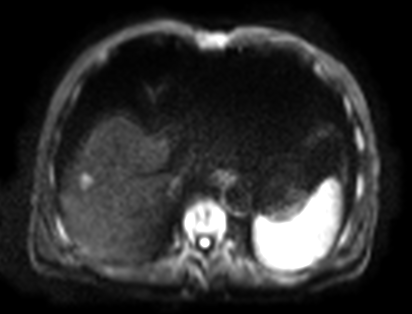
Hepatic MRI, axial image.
Diffusion-weighted, high b-value, b800.
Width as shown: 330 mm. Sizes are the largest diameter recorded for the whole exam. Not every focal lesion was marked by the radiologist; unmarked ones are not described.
{"findings": "This image shows a 12 mm lesion in segment VII. It is hyperintense on high b-value diffusion.",
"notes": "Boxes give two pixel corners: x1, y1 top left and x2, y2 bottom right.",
"position": "Bounding box of the lesion: x1=80 y1=176 x2=92 y2=188.", "impression": "Reading of the full exam: LI-RADS LR-4. The radiologist's working diagnosis was a dysplastic nodule."}